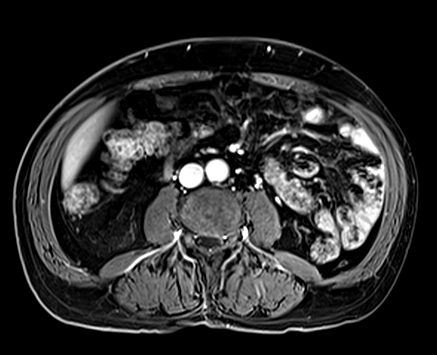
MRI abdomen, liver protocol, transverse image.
T1 fat-sat after contrast, portal venous phase.
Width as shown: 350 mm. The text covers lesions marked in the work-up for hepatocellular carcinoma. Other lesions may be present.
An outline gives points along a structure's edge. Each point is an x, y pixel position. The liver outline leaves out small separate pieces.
Liver outline: 113,102 114,107 104,129 99,134 98,138 80,163 80,166 71,178 67,187 64,189 63,165 65,163 66,151 74,134 90,118.